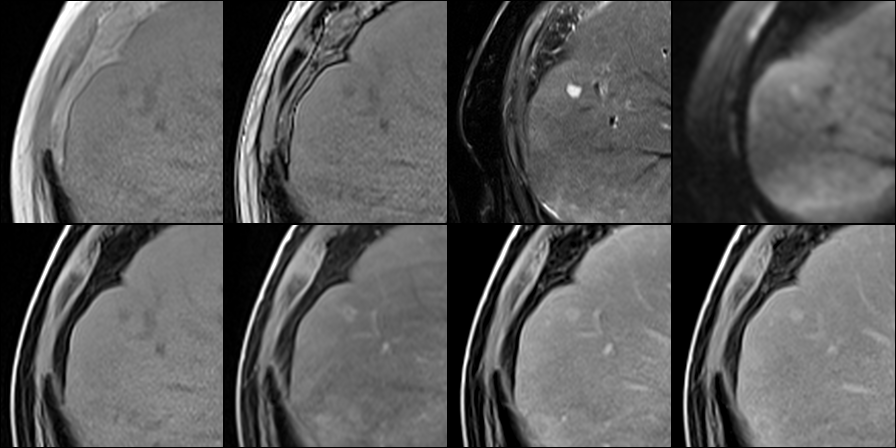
Liver MRI with extracellular contrast, eight enlarged views of one part of the liver in one picture.
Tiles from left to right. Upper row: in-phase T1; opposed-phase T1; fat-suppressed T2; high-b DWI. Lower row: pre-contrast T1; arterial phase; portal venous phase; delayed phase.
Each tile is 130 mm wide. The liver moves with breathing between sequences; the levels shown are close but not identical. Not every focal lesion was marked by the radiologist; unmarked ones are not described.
Reading: A 12 mm observation in segment VIII is seen. It is hyperintense on T2. It is darker than the liver on pre-contrast T1. It is brighter than the liver in the arterial phase. It shows no washout in the portal venous phase and has no enhancing capsule. It shows no washout in the delayed phase. It cannot be told from the liver on high b-value diffusion.
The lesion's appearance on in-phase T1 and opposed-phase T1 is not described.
IMPRESSION: Observation of 12 mm in segment VIII. LR-2, probably benign. Final label: hemangioma.